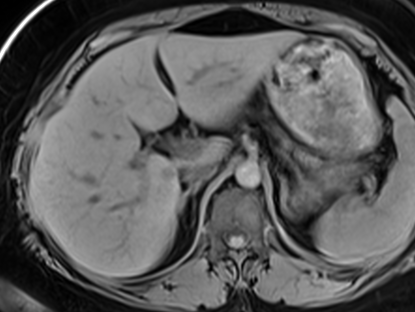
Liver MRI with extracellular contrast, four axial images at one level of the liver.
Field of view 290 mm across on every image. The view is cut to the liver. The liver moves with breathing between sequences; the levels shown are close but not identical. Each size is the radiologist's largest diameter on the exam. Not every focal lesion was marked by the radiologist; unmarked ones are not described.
Image 1: Unenhanced T1 fat-sat. A 14 mm segment V observation is darker than the liver on pre-contrast T1.
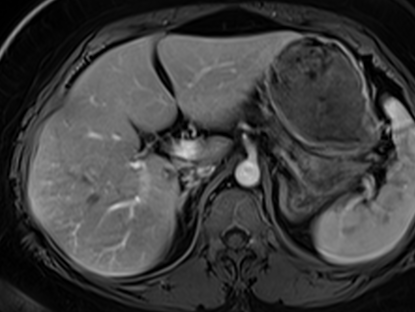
Image 2: Arterial phase T1 with fat suppression. The observation is darker than the liver in the arterial phase.
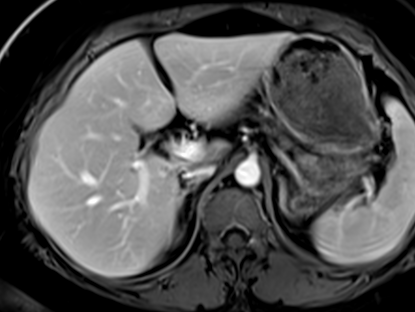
Image 3: Fat-suppressed T1, portal venous phase. The observation has nearly the same signal as the liver in the portal venous phase.
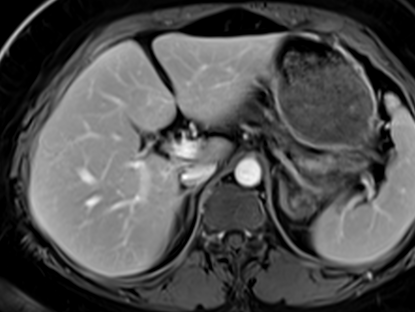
Image 4: Fat-suppressed T1, delayed phase. The observation shows no washout in the delayed phase and shows no capsule.
Conclusion: 14 mm observation in segment V. LR-2, probably benign. Final label: hemangioma.